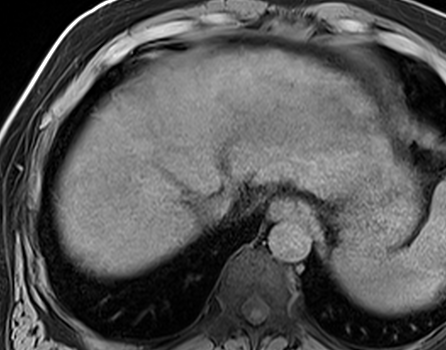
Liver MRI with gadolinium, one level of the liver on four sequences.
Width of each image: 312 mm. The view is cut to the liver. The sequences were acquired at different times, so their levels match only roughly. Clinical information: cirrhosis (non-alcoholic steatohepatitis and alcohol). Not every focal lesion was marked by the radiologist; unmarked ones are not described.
Image 1: Pre-contrast T1 with fat suppression. A 15 mm segment 8 lesion is mildly hyperintense on pre-contrast T1.
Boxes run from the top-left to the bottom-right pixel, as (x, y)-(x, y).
The lesion lies within (133, 139)-(152, 156).
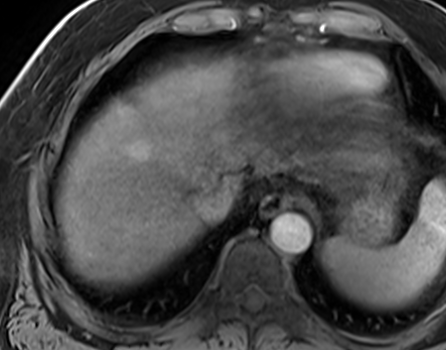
Image 2: Arterial phase T1 with fat suppression. The lesion shows arterial phase hyperenhancement. Bounding box of the lesion: (132, 141)-(148, 161).
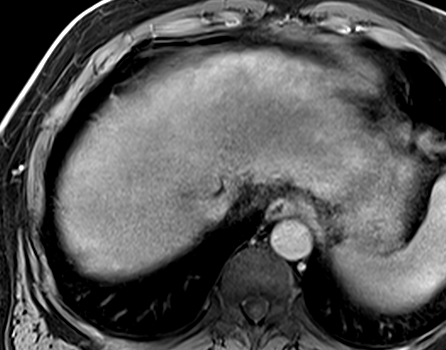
Image 3: Portal venous phase T1 with fat suppression. The lesion cannot be told from the liver in the portal venous phase.
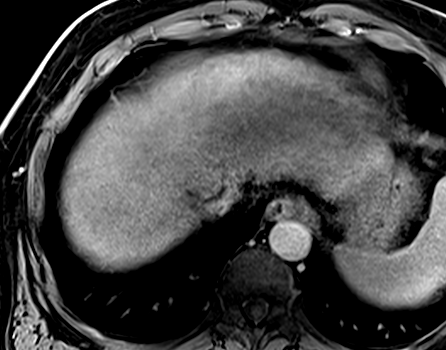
Image 4: Fat-suppressed T1, delayed phase. The lesion cannot be told from the liver in the delayed phase.
Conclusion: 15 mm segment 8 lesion. Major features: arterial phase hyperenhancement. LR-3 (intermediate probability of malignancy). Recorded as a presumed dysplastic nodule; not diagnosed as HCC.